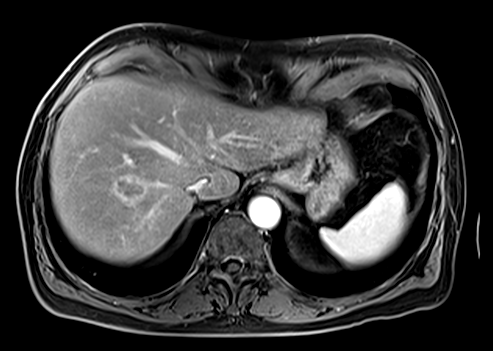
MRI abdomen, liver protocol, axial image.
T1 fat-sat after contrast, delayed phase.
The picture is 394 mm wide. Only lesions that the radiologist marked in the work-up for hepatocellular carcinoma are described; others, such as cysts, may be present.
Description: There is a 30 mm lesion in segment 7. It washes out in the delayed phase and is bordered by an enhancing capsule.
IMPRESSION: Reading of the full exam: LR-5, definitely HCC. Biopsy showed poorly differentiated hepatocellular carcinoma.